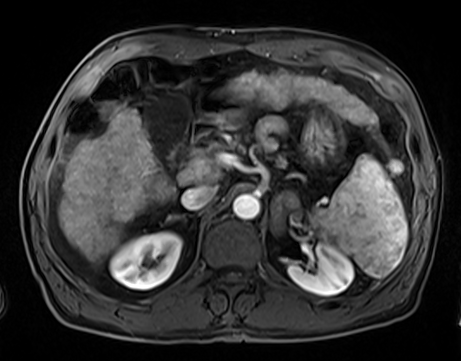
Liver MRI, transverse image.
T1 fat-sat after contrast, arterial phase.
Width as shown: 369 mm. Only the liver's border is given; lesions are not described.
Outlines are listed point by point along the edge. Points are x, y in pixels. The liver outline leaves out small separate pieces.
The liver's border passes through 123,110 125,112 133,111 139,116 140,128 146,140 150,156 168,181 173,194 170,198 146,204 131,218 119,224 119,234 115,243 103,256 96,259 88,256 68,236 63,228 61,206 64,197 64,180 68,167 82,144 85,141 100,138 107,131 112,121. Another part of it: 249,73 253,73 256,77 288,74 319,79 332,86 339,87 346,94 357,99 369,112 375,115 376,121 375,123 356,122 349,118 342,117 323,100 293,100 281,107 275,107 267,103 260,103 257,99 250,100 232,97 227,92 229,88 236,81. A separate part of the liver in this plane: 198,154 211,154 215,175 209,179 198,181 192,180 188,183 181,184 178,175 187,166 191,158.